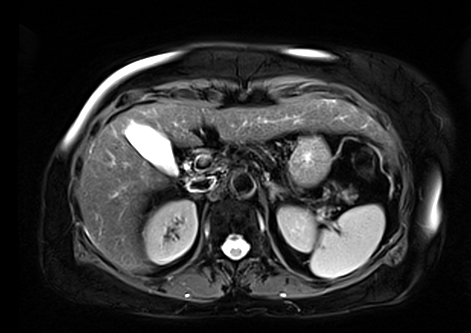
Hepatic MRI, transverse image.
T2 with fat suppression.
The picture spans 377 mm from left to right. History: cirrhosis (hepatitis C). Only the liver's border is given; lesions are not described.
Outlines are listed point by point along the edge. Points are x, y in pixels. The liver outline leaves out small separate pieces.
The liver's border passes through 315,99 345,102 373,121 385,134 390,145 384,144 359,127 293,127 261,139 225,138 219,132 217,124 207,123 203,114 198,118 198,123 186,128 186,132 198,141 184,141 167,130 146,121 138,121 132,118 125,125 121,136 151,168 164,177 161,182 150,187 137,199 131,212 131,240 134,253 140,262 147,266 132,269 114,260 96,242 86,226 77,191 82,183 83,170 99,137 122,113 142,105 152,104 179,105 213,112 263,110 291,102 313,101.